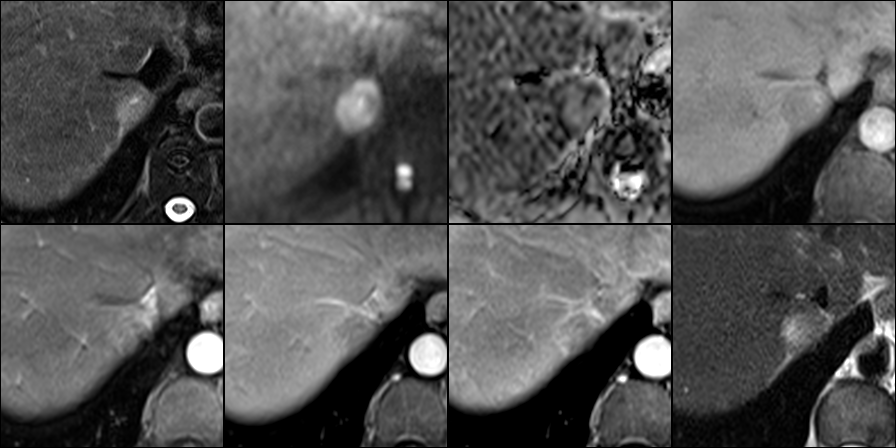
Liver MRI with extracellular contrast, a panel of eight enlarged axial views of the same region.
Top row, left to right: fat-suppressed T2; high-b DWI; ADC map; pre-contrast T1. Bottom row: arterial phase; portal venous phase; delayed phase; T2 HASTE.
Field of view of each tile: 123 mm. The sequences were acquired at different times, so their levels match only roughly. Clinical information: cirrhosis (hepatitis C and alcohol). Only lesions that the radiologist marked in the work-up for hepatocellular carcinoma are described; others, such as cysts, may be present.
- Findings: There is a 32 mm lesion in segment VII. It is brighter than the liver on T2. It is hyperintense on high b-value diffusion. It has a higher ADC than the liver. It has low signal on pre-contrast T1. It is hyperenhancing in the arterial phase. It washes out in the portal venous phase. It shows subtle washout in the delayed phase and has an enhancing capsule. The lesion's high signal on diffusion with a high ADC is T2 shine-through, not restricted diffusion.
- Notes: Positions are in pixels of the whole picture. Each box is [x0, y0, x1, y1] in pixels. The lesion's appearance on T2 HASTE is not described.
- Position: Position of the lesion on the delayed phase tile: [557, 313, 600, 348].
- Impression: 32 mm lesion in segment VII. LR-5, definitely HCC. Biopsy showed moderately differentiated hepatocellular carcinoma.